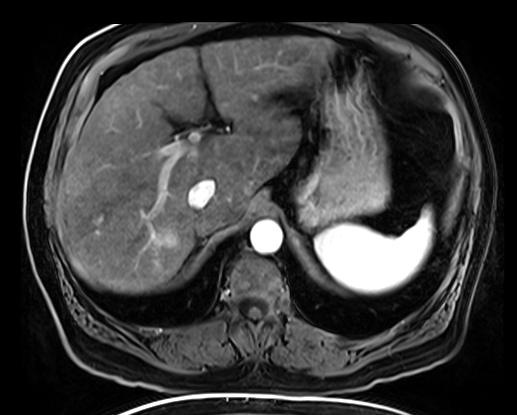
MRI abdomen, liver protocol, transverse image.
Arterial phase T1 with fat suppression.
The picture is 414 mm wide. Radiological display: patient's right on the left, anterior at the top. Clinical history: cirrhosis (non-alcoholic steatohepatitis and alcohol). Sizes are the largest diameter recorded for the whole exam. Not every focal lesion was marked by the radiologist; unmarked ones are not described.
FINDINGS: This image shows a 1.2 cm segment 7 lesion. It shows arterial phase hyperenhancement. This image shows a lesion of 2.8 cm in segment 7. It shows arterial phase hyperenhancement. This slice passes off its center.
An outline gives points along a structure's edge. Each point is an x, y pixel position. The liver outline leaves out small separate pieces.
Outline of the 12 mm lesion in segment 7: 93,217 99,218 101,224 94,224 92,222. Outline of the 28 mm lesion in segment 7: 165,228 170,228 177,238 178,240 175,247 158,244 155,241 156,235.
Conclusion: Whole exam. The 12 mm lesion in segment 7: LR-3, presumed dysplastic nodule. The 28 mm lesion in segment 7: LR-5, biopsy-proven HCC.
The liver's border passes through 285,39 332,43 309,79 270,88 253,97 284,109 294,121 297,140 291,153 260,182 243,211 232,221 205,235 198,235 192,227 192,249 169,278 132,290 109,285 77,252 66,212 70,161 96,105 116,82 134,70 180,51 193,48 196,52 201,105 195,116 171,116 161,104 144,102 171,130 149,153 155,162 166,156 160,163 154,199 144,218 152,221 168,205 176,171 192,147 207,136 228,137 239,128 239,120 224,113 214,95 200,47.